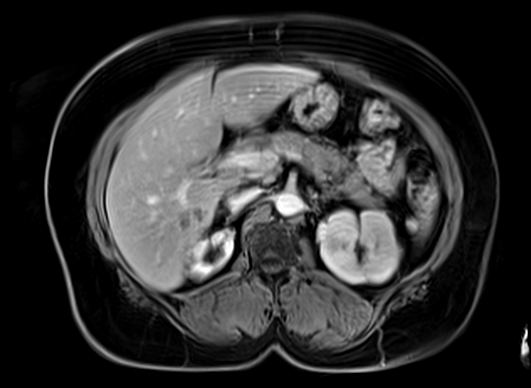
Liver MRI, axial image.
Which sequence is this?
Fat-suppressed T1, delayed phase.
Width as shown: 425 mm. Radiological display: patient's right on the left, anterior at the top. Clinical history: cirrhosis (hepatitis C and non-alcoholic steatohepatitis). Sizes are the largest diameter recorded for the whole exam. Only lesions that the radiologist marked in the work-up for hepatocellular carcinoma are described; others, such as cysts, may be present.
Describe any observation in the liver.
There is a mass of 30 mm in segment 7. It is darker than the liver in the delayed phase (washout).
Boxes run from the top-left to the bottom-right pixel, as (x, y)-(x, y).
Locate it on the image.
Bounding box of the mass: (180, 207)-(207, 231).
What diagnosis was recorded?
Reading of the full exam: LI-RADS category LR-5 (definitely HCC). Biopsy: well differentiated hepatocellular carcinoma.